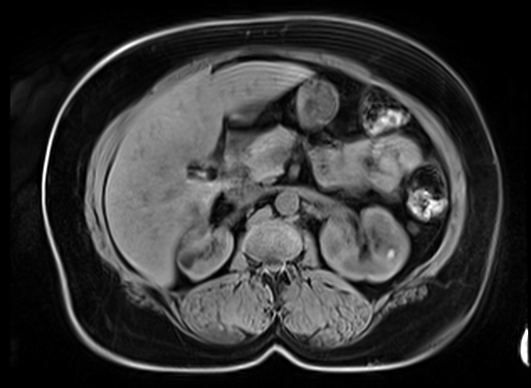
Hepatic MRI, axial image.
Fat-suppressed T1 before contrast.
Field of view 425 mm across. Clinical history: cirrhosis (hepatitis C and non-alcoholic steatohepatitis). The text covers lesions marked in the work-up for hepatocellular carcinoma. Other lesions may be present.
Description: There is a 3.0 cm segment VII lesion. It is hypointense on pre-contrast T1.
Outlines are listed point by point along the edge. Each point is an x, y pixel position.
The outline of the lesion runs through (197, 205) (204, 205) (207, 208) (209, 219) (204, 224) (192, 231) (189, 231) (183, 225) (183, 217) (188, 210).
Impression: On the whole exam it was read as LI-RADS LR-5. Tissue diagnosis: well differentiated HCC.